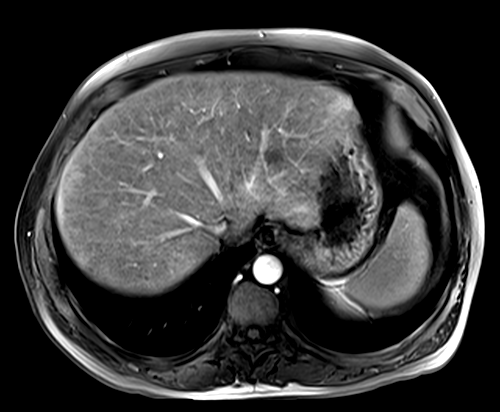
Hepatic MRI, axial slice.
Fat-suppressed T1, portal venous phase.
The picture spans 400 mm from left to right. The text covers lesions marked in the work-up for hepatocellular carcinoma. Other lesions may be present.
Description: There is a 28 mm segment II lesion. It is partly darker than the liver in the portal venous phase (subtle washout) and has an enhancing capsule. This slice passes off its center.
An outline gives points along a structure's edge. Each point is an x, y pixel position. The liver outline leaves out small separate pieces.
The outline of the lesion runs through 293,211 303,211 307,216 307,219 301,223 291,221 288,218 288,215.
IMPRESSION: Reading of the full exam: LI-RADS LR-5. Diagnosed as hepatocellular carcinoma on imaging.
Liver outline: 157,77 262,77 264,79 332,83 334,85 339,85 347,89 353,96 359,108 358,138 351,148 326,173 322,180 323,223 317,229 287,229 270,218 263,216 239,240 229,245 228,248 218,254 198,271 195,271 183,279 179,279 167,293 157,298 109,295 101,292 96,287 91,275 77,257 63,233 62,221 60,219 60,178 66,165 74,156 87,135 96,116 106,105 117,97 122,97 145,83 151,82.